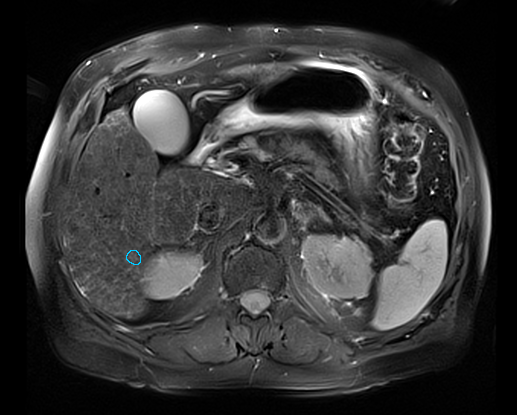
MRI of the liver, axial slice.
T2 with fat suppression.
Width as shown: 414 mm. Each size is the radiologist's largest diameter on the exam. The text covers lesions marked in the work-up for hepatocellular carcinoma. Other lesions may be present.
Reading: 12 mm segment 6 lesion. It is hyperintense on T2.
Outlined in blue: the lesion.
Conclusion: With all sequences, the radiologist's category is LI-RADS LR-5. Diagnosed as hepatocellular carcinoma on imaging.